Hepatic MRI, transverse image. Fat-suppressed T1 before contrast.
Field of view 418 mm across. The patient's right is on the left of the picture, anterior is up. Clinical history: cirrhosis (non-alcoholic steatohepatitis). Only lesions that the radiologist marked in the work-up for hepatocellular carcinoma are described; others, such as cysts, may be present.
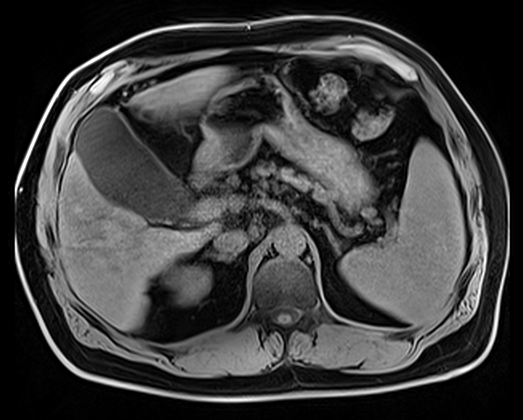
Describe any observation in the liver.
21 mm lesion in segment VI. It has nearly the same signal as the liver on pre-contrast T1.